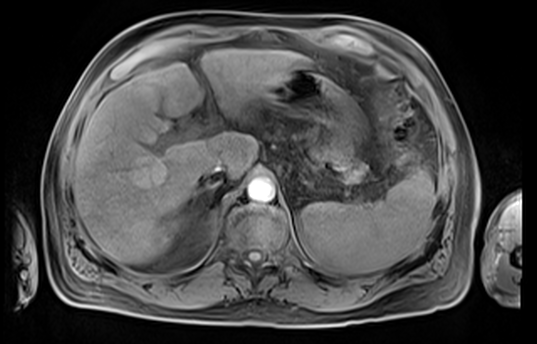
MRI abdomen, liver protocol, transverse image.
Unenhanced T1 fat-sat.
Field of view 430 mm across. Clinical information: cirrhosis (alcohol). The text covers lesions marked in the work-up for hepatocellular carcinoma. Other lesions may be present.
Description: Observation of 34 mm in segment 5. It has high signal on pre-contrast T1.